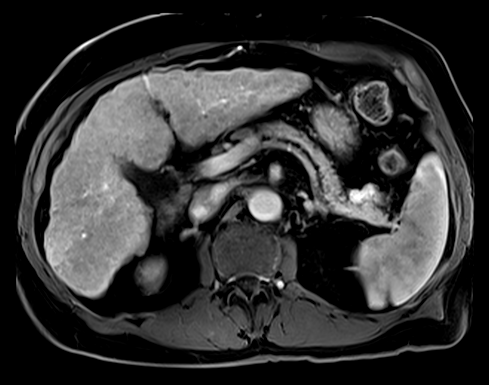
MRI abdomen, liver protocol, axial slice.
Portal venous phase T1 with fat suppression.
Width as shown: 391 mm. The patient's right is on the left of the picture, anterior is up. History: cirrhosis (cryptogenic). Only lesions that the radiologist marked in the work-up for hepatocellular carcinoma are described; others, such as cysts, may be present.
There is a 45 mm lesion in segment 4. It is about isointense to the liver in the portal venous phase and shows no capsule. The radiologist also recorded washout in the portal venous phase, which is at most subtle on this image.
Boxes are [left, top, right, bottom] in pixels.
Position of the lesion: [96, 102, 143, 138]. Reading of the full exam: LR-5, definitely HCC. HCC by imaging criteria.